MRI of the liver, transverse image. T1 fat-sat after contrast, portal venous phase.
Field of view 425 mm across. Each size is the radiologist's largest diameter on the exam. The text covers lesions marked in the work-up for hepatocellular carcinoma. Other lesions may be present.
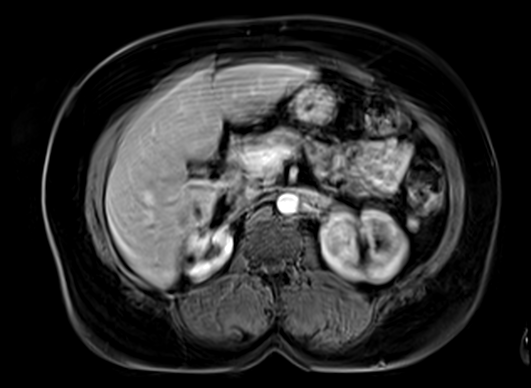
Reading: There is a 30 mm segment VII observation. It is darker than the liver in the portal venous phase (washout).
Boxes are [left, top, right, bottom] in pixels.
Bounding box of the observation: [178, 202, 207, 229].
Conclusion: On the whole exam it was read as LI-RADS LR-5. Biopsy showed well differentiated hepatocellular carcinoma.